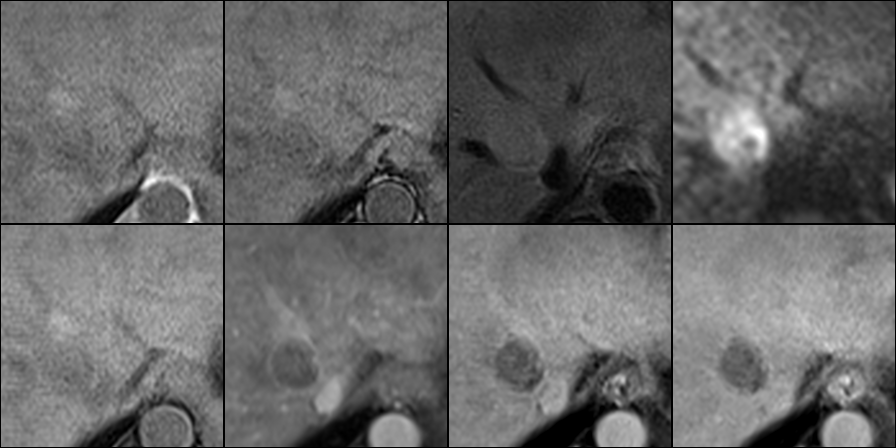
Liver MRI with gadolinium, a panel of eight enlarged axial views of the same region.
Tiles from left to right. Upper row: in-phase T1; opposed-phase T1; fat-suppressed T2; high-b DWI. Lower row: pre-contrast T1; arterial phase; portal venous phase; delayed phase.
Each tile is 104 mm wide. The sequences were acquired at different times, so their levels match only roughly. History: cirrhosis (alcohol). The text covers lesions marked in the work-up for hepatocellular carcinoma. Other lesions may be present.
Reading: There is a 28 mm segment 8 observation. It is mildly hyperintense on T2. It is much brighter than the liver on high b-value diffusion. It is darker than the liver on pre-contrast T1. It is darker than the liver in the arterial phase. It is darker than the liver in the portal venous phase. It is darker than the liver in the delayed phase. An enhancing capsule was recorded for this lesion. Arterial phase hyperenhancement was recorded for this lesion but is not obvious on these views.
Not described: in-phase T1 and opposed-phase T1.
Impression: Observation of 28 mm in segment 8. Major LI-RADS features recorded: arterial phase hyperenhancement and an enhancing capsule. Further features on the exam: necrosis. LR-5 (definitely HCC). Biopsy showed hepatocellular carcinoma. Also in view: a 24 mm observation in segment 8 (LR-5, biopsy-proven HCC).